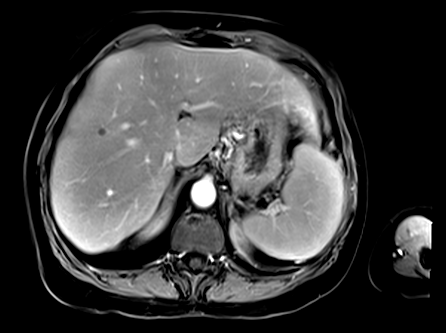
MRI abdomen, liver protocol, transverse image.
T1 fat-sat after contrast, portal venous phase.
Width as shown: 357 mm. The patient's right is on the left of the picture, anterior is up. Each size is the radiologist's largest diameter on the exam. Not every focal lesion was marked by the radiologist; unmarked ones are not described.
1.2 cm segment VIII nodule. It is darker than the liver in the portal venous phase. An enhancing capsule in the portal venous phase was recorded for this lesion. With all sequences, the radiologist's category is LI-RADS category LR-4 (probably HCC). Tissue diagnosis: moderately differentiated HCC.